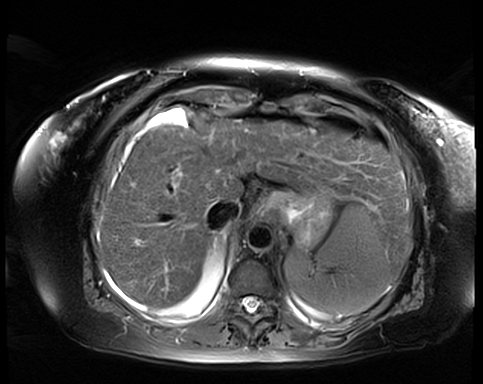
Hepatic MRI, transverse image.
Fat-suppressed T2.
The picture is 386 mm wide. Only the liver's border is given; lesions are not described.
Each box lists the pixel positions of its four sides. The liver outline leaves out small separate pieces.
The liver lies within left=104, top=120, right=407, bottom=302.